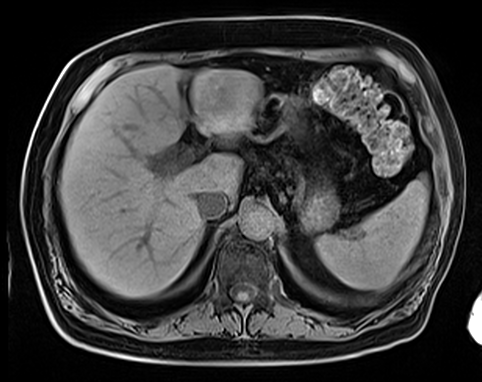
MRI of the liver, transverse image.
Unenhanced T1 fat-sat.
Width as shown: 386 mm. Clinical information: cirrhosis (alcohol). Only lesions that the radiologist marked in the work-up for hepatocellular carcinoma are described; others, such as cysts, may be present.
This image shows a 6.2 cm observation in segments 2 and 3. It is hypointense on pre-contrast T1.